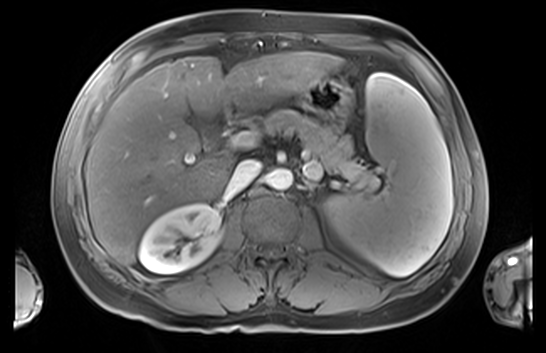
MRI abdomen, liver protocol, axial slice.
Arterial phase T1 with fat suppression.
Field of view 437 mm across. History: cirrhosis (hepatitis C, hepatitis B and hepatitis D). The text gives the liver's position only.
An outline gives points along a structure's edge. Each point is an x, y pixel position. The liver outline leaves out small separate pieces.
Liver outline: (207, 56) (225, 57) (227, 59) (270, 56) (325, 56) (334, 57) (345, 66) (336, 75) (330, 76) (320, 83) (315, 83) (306, 90) (295, 93) (288, 100) (281, 103) (279, 107) (268, 113) (261, 113) (254, 117) (244, 130) (245, 139) (253, 147) (253, 167) (216, 202) (204, 204) (199, 207) (170, 209) (164, 212) (150, 227) (140, 243) (137, 245) (137, 257) (135, 261) (131, 261) (124, 254) (120, 253) (111, 242) (101, 234) (94, 224) (92, 215) (89, 212) (89, 195) (87, 193) (87, 152) (89, 150) (89, 133) (97, 122) (99, 111) (106, 105) (108, 99) (118, 89) (127, 84) (136, 74) (152, 69) (156, 66) (163, 66) (169, 62) (183, 61) (189, 57).